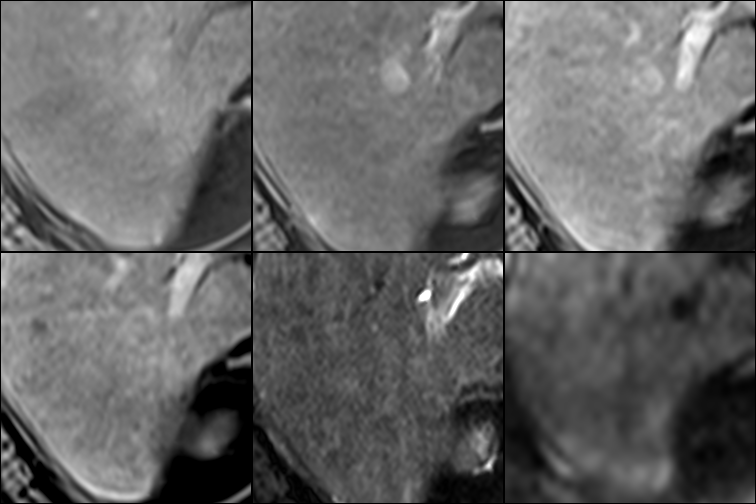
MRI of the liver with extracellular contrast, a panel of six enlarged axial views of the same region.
Tiles from left to right. Upper row: pre-contrast T1; arterial phase; portal venous phase. Lower row: delayed phase; fat-suppressed T2; high-b DWI.
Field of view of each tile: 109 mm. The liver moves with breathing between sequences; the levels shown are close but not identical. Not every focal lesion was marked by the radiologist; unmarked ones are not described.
{"findings": "A 17 mm segment 6 observation is seen. It is brighter than the liver on pre-contrast T1. It enhances more than the liver in the arterial phase. It has nearly the same signal as the liver in the portal venous phase. It is about isointense to the liver in the delayed phase and has an enhancing capsule. It has no correlate on T2 or on high b-value diffusion. Washout was recorded for this lesion and is subtle at most on these views.",
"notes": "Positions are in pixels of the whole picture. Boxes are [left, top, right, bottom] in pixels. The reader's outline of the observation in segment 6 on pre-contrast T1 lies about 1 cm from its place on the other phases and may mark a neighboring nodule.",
"position": "On the arterial phase tile, the observation lies within [383, 59, 408, 93]. On the delayed phase tile, the observation lies within [127, 312, 156, 347].", "impression": "17 mm observation in segment 6. LR-5 (definitely HCC). Diagnosed as hepatocellular carcinoma on imaging."}